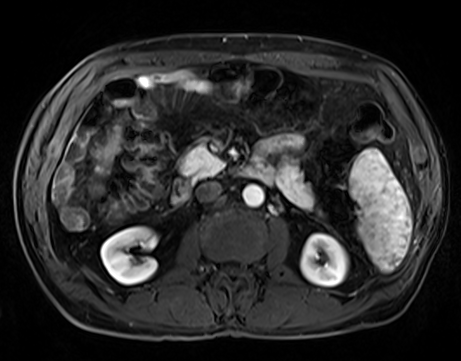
MRI of the liver, axial slice.
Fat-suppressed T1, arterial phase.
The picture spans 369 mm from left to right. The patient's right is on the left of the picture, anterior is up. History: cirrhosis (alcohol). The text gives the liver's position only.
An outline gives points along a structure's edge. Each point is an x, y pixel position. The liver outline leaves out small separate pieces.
Liver outline: 119,124 121,125 121,131 117,150 113,155 107,171 101,176 96,177 95,172 98,163 98,151 106,141 109,133.